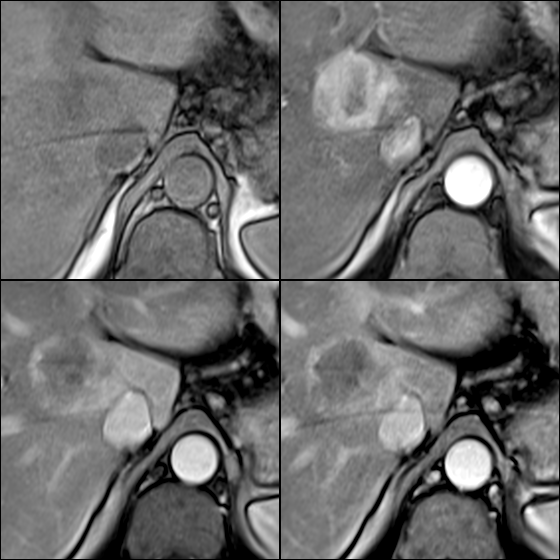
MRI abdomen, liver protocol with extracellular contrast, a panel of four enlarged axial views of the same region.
Top row, left to right: pre-contrast T1; arterial phase. Bottom row: portal venous phase; delayed phase.
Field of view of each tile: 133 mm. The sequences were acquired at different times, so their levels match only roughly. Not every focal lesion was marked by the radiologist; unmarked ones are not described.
There is a mass of 7.0 cm in segment 1. It is darker than the liver on pre-contrast T1. It shows arterial phase hyperenhancement. It is darker than the liver in the portal venous phase (washout) and is bordered by an enhancing capsule. It is darker than the liver in the delayed phase (washout).
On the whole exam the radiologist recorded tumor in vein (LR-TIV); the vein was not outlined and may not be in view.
Also recorded: mosaic architecture. Recorded as hepatocellular carcinoma.